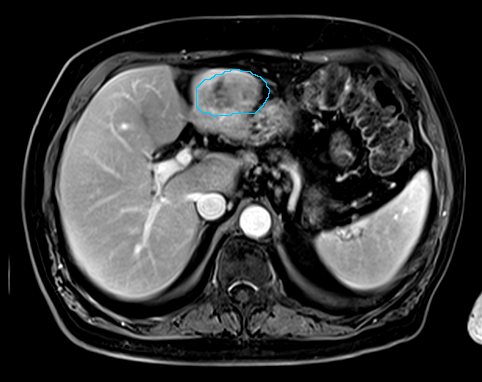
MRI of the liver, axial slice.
Portal venous phase T1 with fat suppression.
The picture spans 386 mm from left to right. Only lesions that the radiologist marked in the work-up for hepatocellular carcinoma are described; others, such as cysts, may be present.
FINDINGS: This image shows a lesion of 6.2 cm in segments 2 and 3. It is darker than the liver in the portal venous phase (washout). An enhancing capsule in the portal venous phase was recorded for this lesion.
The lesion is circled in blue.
Summary: On the whole exam it was read as LR-5, definitely HCC. HCC by imaging criteria.